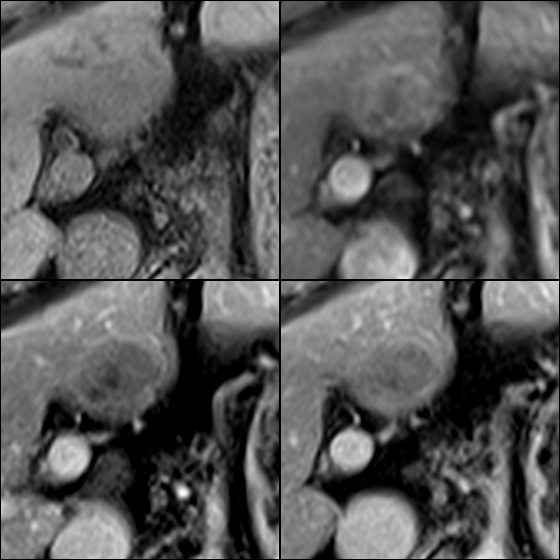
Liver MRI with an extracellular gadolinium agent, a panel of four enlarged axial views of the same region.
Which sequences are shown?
Top row, left to right: pre-contrast T1; arterial phase. Bottom row: portal venous phase; delayed phase.
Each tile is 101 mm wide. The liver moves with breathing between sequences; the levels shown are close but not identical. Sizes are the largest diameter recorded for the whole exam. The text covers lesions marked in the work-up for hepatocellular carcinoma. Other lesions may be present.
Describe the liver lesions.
This image shows a lesion of 4.4 cm in segment 4. It has low signal on pre-contrast T1. It has nearly the same signal as the liver in the arterial phase. It is darker than the liver in the portal venous phase (washout). It shows washout in the delayed phase. An enhancing capsule was recorded for this lesion. Arterial phase hyperenhancement was recorded for this lesion but is not obvious on these views.
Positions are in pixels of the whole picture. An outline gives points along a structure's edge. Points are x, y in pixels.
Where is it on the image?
Outline of the lesion on the pre-contrast T1 tile: 142,56 153,56 163,66 164,91 160,104 147,117 123,128 106,128 90,121 79,110 79,93 86,79 96,69. Outline of the lesion on the arterial phase tile: 415,57 437,60 453,86 451,103 439,119 413,139 395,146 380,144 361,130 351,114 349,100 353,88 365,74.
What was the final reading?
4.4 cm lesion in segment 4. Major LI-RADS features recorded: arterial phase hyperenhancement, washout and an enhancing capsule. Also recorded: fat in the lesion. LI-RADS LR-5. Diagnosed as hepatocellular carcinoma on imaging.